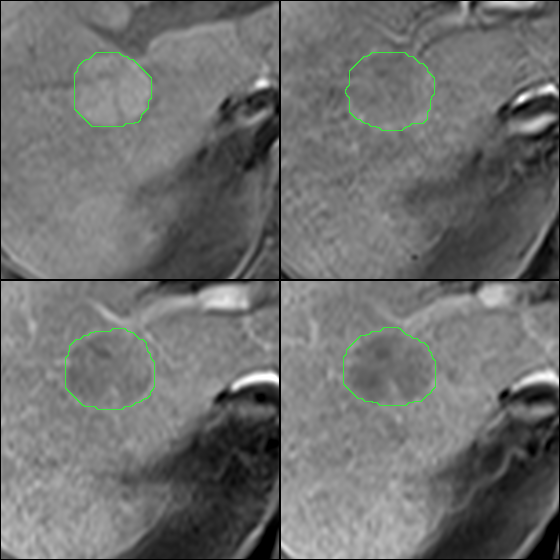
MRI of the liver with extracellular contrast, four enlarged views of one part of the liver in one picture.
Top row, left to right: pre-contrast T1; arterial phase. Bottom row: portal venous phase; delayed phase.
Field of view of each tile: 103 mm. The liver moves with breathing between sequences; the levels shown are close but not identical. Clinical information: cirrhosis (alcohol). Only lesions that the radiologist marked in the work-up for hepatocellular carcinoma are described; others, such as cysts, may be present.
Findings: This image shows a 34 mm observation in segment 5. It is hyperintense on pre-contrast T1. It is about isointense to the liver in the arterial phase. It is darker than the liver in the portal venous phase (washout). It washes out in the delayed phase. The radiologist also recorded an enhancing capsule. Arterial phase hyperenhancement was recorded for this lesion but is not obvious on these views.
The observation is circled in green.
Impression: Observation of 34 mm in segment 5. Major LI-RADS features recorded: arterial phase hyperenhancement, washout and an enhancing capsule. Also recorded: nodule-in-nodule architecture and fat in the lesion. LI-RADS LR-5. Biopsy showed well differentiated hepatocellular carcinoma.